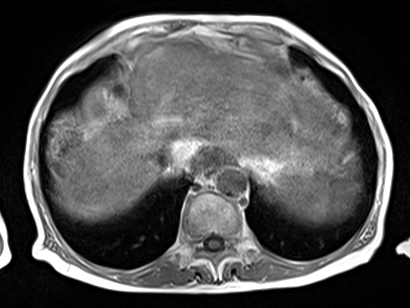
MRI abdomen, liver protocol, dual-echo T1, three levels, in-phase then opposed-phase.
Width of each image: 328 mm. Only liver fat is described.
Image 1: In-phase T1.
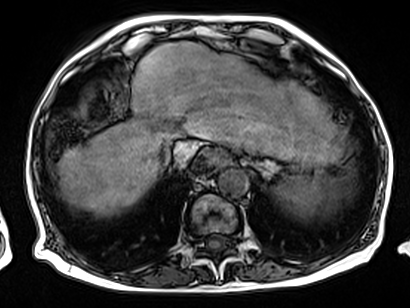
Image 2: Opposed-phase T1.
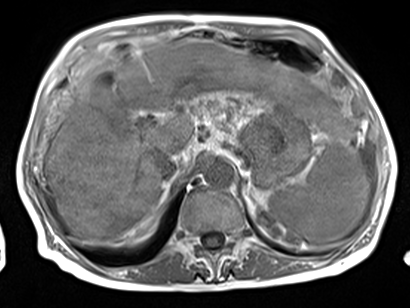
Image 3: T1 in-phase.
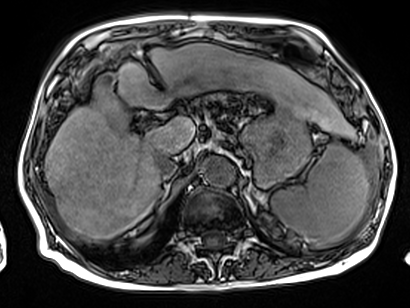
Image 4: Opposed-phase T1.
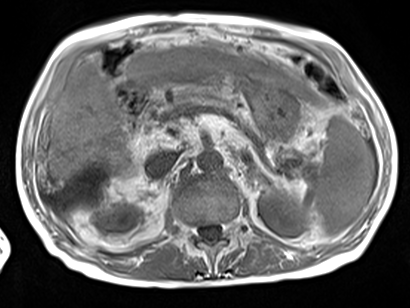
Image 5: In-phase T1.
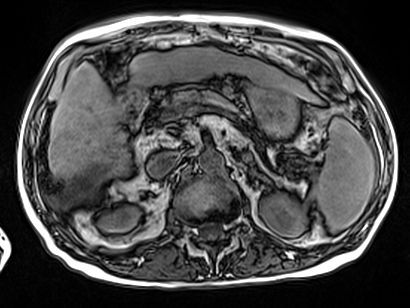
Image 6: T1 out-of-phase.
- Findings: The liver keeps its signal on the opposed-phase images.
- Impression: No steatosis.